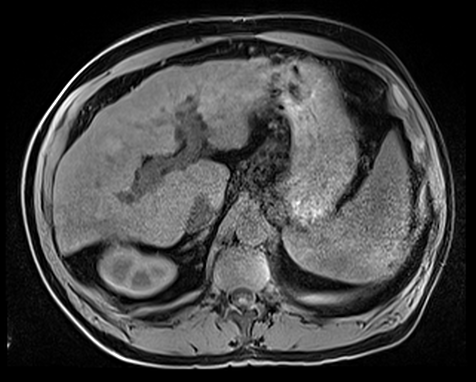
MRI of the liver, axial slice.
Pre-contrast T1 with fat suppression.
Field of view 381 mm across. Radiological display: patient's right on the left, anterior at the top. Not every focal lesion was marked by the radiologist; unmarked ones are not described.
This image shows a 28 mm nodule in segment VIII. It is slightly brighter than the liver on pre-contrast T1. It is cut away from its widest part here.
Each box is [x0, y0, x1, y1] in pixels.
Bounding box of the nodule: [102, 134, 120, 153].